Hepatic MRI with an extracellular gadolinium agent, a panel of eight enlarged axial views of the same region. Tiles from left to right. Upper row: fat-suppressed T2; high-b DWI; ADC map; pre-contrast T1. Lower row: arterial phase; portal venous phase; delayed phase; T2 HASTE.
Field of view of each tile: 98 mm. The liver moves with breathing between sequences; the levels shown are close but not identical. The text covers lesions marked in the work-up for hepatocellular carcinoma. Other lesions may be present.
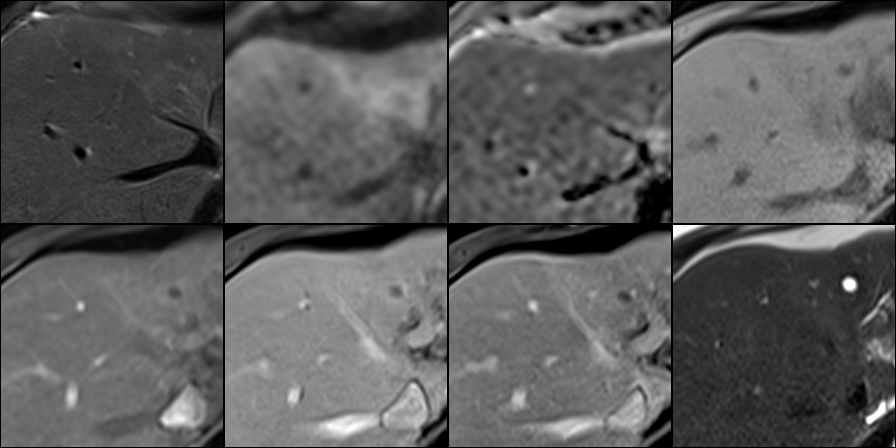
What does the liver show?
No hepatocellular carcinoma was diagnosed in this patient. Known cirrhosis.